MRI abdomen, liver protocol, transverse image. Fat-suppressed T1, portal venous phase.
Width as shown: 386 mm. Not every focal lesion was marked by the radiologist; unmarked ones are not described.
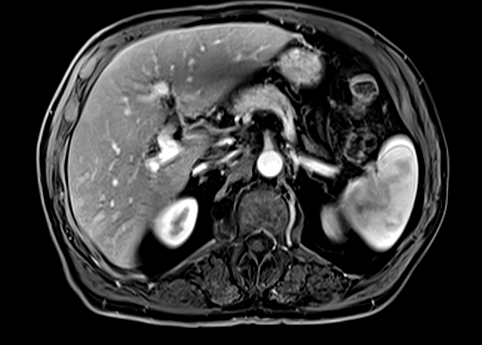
- Impression: This patient had no HCC. Background: cirrhosis.